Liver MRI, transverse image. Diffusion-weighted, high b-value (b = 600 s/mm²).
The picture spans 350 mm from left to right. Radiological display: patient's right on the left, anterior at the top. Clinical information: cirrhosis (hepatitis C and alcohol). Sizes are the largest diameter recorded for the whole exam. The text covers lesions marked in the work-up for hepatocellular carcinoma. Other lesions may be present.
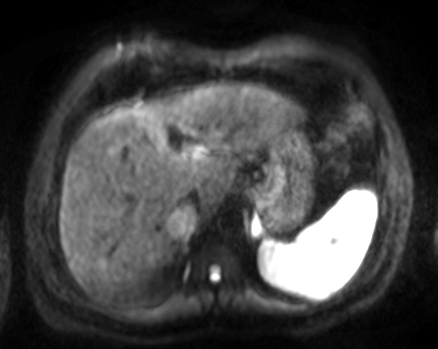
FINDINGS: A 32 mm observation in segment 7 is seen. It is hyperintense on high b-value diffusion.
IMPRESSION: On the whole exam it was read as LI-RADS LR-5. Tissue diagnosis: moderately differentiated HCC.